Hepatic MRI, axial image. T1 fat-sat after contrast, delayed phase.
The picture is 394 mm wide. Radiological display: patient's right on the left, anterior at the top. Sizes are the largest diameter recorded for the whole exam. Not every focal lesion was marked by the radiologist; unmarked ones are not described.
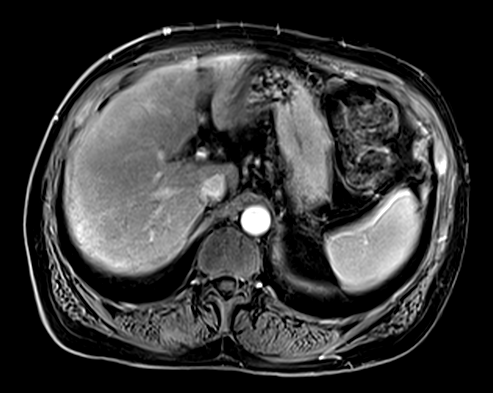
Findings: This image shows a 3.5 cm lesion in segment VIII. It is brighter than the liver in the delayed phase and has no enhancing capsule. It is cut away from its widest part here. The radiologist also recorded washout in the delayed phase, which is hard to see on this image.
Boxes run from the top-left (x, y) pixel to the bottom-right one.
Position of the lesion: (93, 119) to (117, 145).